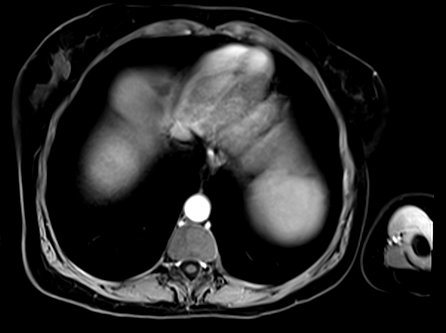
MRI abdomen, liver protocol, T1 fat-sat after contrast, delayed phase, series of seven axial images through the liver, cranial to caudal.
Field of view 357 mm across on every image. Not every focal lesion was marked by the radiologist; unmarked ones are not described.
(1/7)
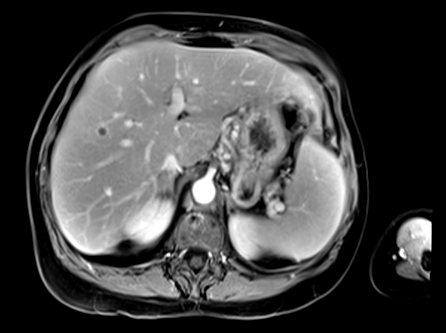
(2/7) A lesion of 12 mm in segment VIII is darker than the liver in the delayed phase.
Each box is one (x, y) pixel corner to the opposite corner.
The lesion lies within (96, 126) to (108, 137).
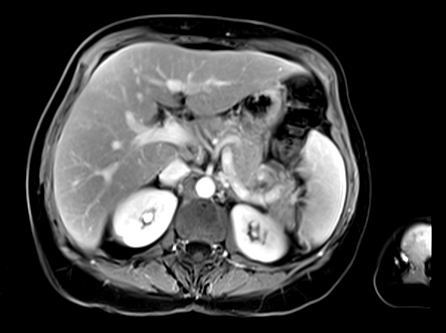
(3/7)
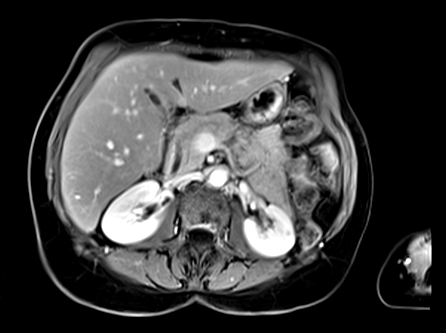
(4/7)
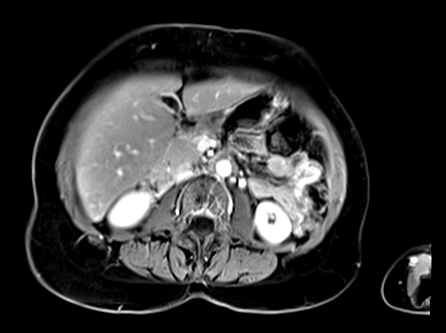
(5/7)
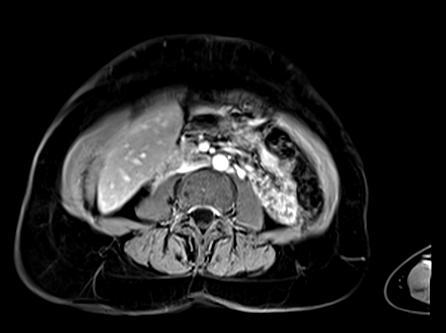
(6/7)
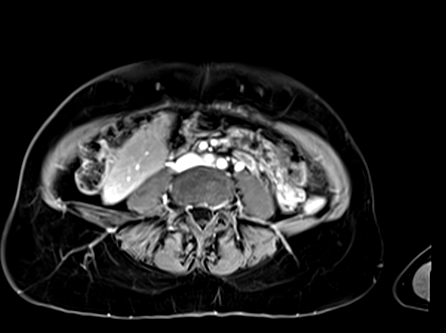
(7/7)
- Impression: One lesion marked on this exam: 12 mm lesion in segment VIII, LR-4, biopsy-proven HCC. Single tumor, very early stage by the Barcelona criteria. Background: cirrhosis. Background liver as recorded for the exam: mild cirrhotic distortion and varices as a sign of portal hypertension.